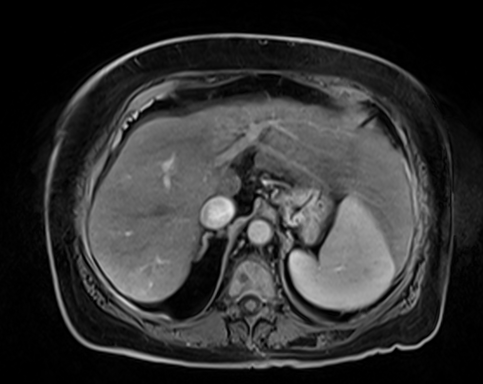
MRI abdomen, liver protocol, transverse image.
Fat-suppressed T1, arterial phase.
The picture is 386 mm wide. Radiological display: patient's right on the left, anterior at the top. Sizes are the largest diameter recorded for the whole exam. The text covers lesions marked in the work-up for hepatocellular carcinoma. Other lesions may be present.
- Findings: There is a 4.4 cm lesion in segment 4. It shows faint arterial phase hyperenhancement. It is cut away from its widest part here.
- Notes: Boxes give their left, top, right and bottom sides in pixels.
- Position: Position of the lesion: left=213, top=117, right=237, bottom=151.
- Impression: With all sequences, the radiologist's category is LI-RADS category LR-5 (definitely HCC). HCC by imaging criteria.